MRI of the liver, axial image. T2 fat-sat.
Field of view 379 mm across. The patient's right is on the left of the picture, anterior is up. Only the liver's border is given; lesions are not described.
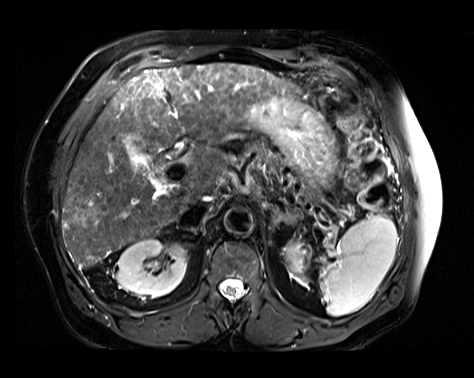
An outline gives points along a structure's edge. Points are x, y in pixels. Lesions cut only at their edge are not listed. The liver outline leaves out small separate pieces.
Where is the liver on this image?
Liver outline: 215,66 236,66 256,69 268,74 276,82 292,88 293,92 265,92 257,95 248,103 247,110 243,113 247,125 245,134 231,135 228,140 222,140 219,142 218,147 214,151 218,159 214,172 199,189 197,194 188,200 178,212 174,213 171,217 160,221 147,230 114,244 89,261 82,261 79,258 76,258 67,232 65,213 67,196 70,191 76,169 82,160 86,143 102,120 111,102 121,89 137,78 161,73 166,70.